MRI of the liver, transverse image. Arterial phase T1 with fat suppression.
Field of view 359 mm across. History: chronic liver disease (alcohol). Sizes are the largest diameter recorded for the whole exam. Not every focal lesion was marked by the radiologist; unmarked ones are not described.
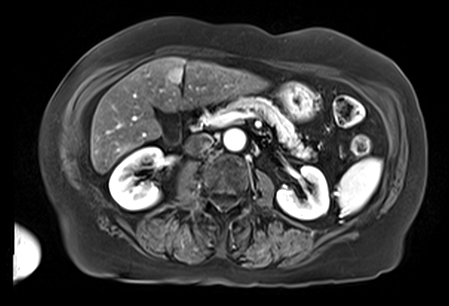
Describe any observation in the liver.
A 14 mm segment IV lesion is seen. It is hyperenhancing in the arterial phase.
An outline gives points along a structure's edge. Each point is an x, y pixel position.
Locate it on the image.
Outline of the lesion: 175,69 181,69 181,77 178,83 172,81 169,77 170,73.
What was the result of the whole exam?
On the whole exam it was read as LR-5, definitely HCC. Biopsy: well differentiated hepatocellular carcinoma.